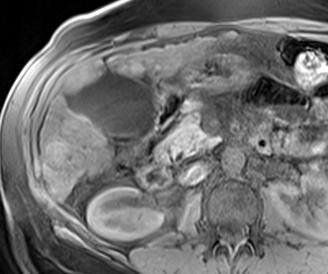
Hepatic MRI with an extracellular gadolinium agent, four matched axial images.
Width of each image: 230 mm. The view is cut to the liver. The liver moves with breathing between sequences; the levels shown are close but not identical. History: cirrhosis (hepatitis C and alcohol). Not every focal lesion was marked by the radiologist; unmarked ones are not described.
Image 1: Fat-suppressed T1 before contrast. A nodule of 21 mm in segment VI has high signal on pre-contrast T1.
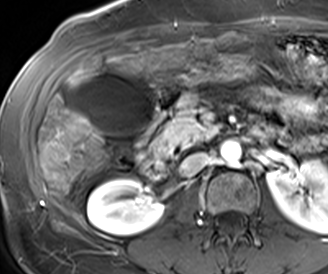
Image 2: T1 fat-sat after contrast, arterial phase. The nodule is hyperintense in the arterial phase.
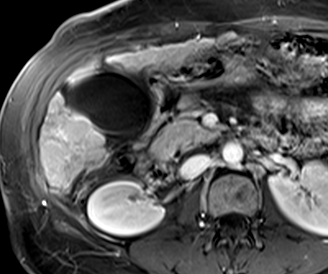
Image 3: T1 fat-sat after contrast, portal venous phase. The nodule cannot be told from the liver in the portal venous phase.
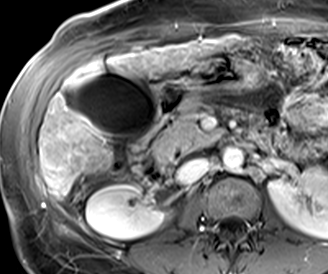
Image 4: Fat-suppressed T1, delayed phase. The nodule shows subtle washout in the delayed phase.
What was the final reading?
Nodule of 21 mm in segment VI. Major features: arterial phase hyperenhancement and washout. LR-5, definitely HCC. HCC by imaging criteria.